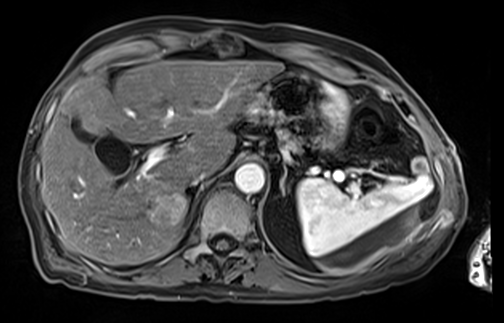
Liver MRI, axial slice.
T1 fat-sat after contrast, arterial phase.
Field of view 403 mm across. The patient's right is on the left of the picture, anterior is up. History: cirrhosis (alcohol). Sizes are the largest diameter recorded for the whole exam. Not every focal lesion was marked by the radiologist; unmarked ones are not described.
Description: This image shows a 35 mm segment VII observation. It is hyperenhancing in the arterial phase.
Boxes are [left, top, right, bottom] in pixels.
The observation lies within [145, 190, 189, 225].
IMPRESSION: Reading of the full exam: LR-5 (definitely HCC). Biopsy showed well differentiated hepatocellular carcinoma.